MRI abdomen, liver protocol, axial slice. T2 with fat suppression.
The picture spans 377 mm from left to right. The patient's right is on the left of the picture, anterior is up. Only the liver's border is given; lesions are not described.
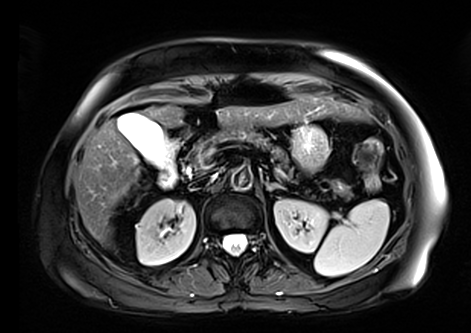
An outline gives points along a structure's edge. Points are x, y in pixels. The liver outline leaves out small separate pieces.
Liver outline: 112,120 113,129 122,138 130,155 137,161 130,166 128,171 131,174 138,171 139,174 136,180 126,187 116,198 108,212 105,222 108,237 108,243 106,244 86,223 82,203 80,201 80,181 82,179 86,159 94,142. Another part of it: 305,99 316,99 318,101 327,101 333,104 342,105 366,115 370,121 346,120 335,114 327,114 324,117 309,121 290,120 275,126 265,126 263,124 235,124 233,126 224,126 219,121 218,111 222,108 248,108 256,110 259,108 271,108 279,105 287,105 293,102 303,101. A separate part of the liver in this plane: 167,107 178,108 181,110 181,114 178,117 180,122 178,124 166,124 156,118 151,111 153,109 164,110.